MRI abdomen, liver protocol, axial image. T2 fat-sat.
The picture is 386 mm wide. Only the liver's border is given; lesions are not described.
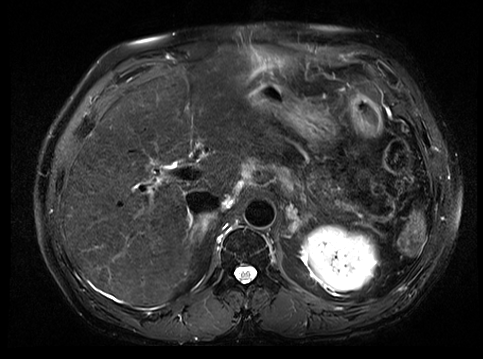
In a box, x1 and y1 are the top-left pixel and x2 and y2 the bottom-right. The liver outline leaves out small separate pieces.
Bounding box of the liver: x1=63 y1=52 x2=283 y2=301.